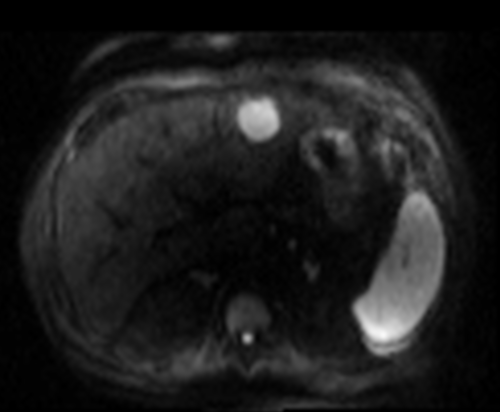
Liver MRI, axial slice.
DWI at high b-value (b = 800).
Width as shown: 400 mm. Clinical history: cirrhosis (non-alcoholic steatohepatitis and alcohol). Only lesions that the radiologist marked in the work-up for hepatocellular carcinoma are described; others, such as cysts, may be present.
- Findings: An observation of 4.2 cm in segment 3 is seen. It is markedly hyperintense on high b-value diffusion.
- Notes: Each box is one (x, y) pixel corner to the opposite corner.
- Position: The observation lies within (238, 97) to (278, 141).